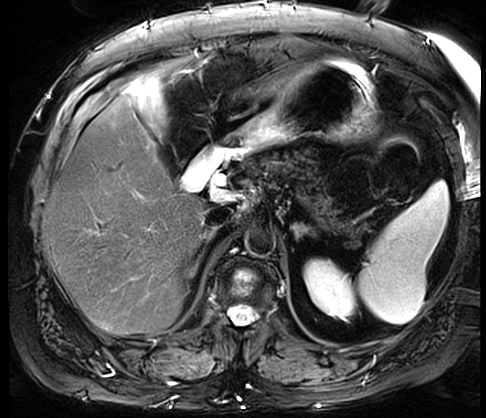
Liver MRI, transverse image.
Fat-suppressed T2.
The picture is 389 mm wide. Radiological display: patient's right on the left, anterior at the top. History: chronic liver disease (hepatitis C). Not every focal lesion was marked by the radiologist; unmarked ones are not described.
Summary: This patient had no HCC.
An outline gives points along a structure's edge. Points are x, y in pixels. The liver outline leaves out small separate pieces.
The liver's border passes through (122, 98) (126, 101) (138, 126) (143, 132) (149, 144) (149, 149) (155, 159) (156, 165) (168, 186) (175, 192) (186, 197) (198, 199) (202, 203) (199, 237) (181, 267) (181, 306) (169, 322) (156, 329) (124, 329) (121, 327) (110, 327) (95, 319) (78, 301) (69, 276) (57, 257) (54, 242) (52, 240) (52, 203) (54, 201) (55, 190) (60, 177) (70, 160) (75, 155) (80, 142) (86, 133) (101, 119) (103, 119) (104, 116).